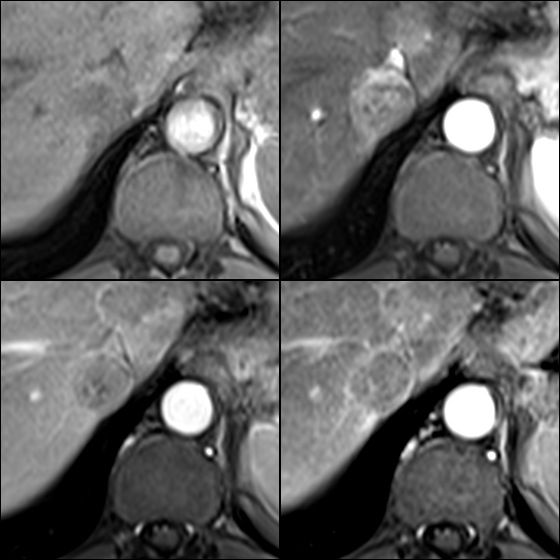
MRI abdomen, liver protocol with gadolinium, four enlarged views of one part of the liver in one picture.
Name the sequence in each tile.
Top row, left to right: pre-contrast T1; arterial phase. Bottom row: portal venous phase; delayed phase.
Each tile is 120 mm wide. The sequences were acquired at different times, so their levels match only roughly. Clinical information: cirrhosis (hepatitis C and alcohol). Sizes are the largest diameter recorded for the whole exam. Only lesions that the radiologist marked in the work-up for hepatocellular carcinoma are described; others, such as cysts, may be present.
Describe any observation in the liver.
This image shows a lesion of 32 mm in segment 7. It is darker than the liver on pre-contrast T1. It shows arterial phase hyperenhancement. It shows washout in the portal venous phase. It shows subtle washout in the delayed phase and is bordered by an enhancing capsule.
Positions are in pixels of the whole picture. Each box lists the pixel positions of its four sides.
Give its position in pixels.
On the portal venous phase tile, the lesion lies within left=67, top=351, right=132, bottom=409.
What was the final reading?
32 mm lesion in segment 7. LI-RADS category LR-5 (definitely HCC). Biopsy: moderately differentiated hepatocellular carcinoma.